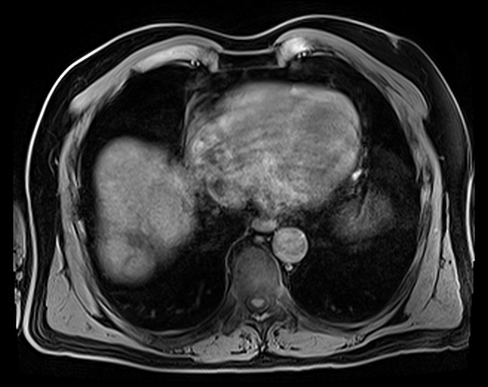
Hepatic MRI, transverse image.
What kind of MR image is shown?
Fat-suppressed T1 before contrast.
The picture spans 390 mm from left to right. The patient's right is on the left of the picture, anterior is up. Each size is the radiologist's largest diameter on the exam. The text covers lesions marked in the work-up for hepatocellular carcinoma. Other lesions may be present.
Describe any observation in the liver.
A 70 mm segment VIII mass is seen. It is about isointense to the liver on pre-contrast T1. This slice passes off its center.
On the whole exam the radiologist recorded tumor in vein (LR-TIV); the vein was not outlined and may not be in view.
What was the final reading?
Recorded diagnosis: HCC.